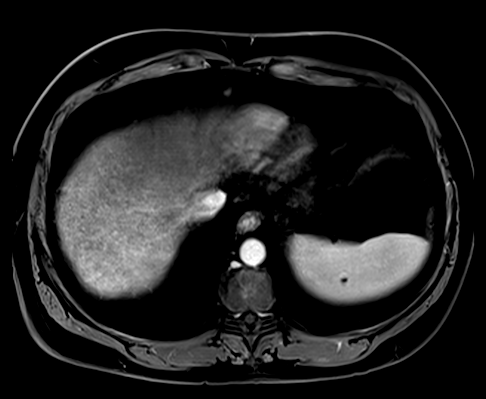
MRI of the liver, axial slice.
T1 fat-sat after contrast, delayed phase.
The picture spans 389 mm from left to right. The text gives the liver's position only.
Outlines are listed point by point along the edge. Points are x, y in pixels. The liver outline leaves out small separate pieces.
The liver's border passes through 175,110 209,110 227,114 235,121 241,131 238,143 227,168 226,175 218,184 217,191 211,202 198,216 187,233 177,254 169,263 157,291 137,300 107,299 93,290 81,279 74,267 63,255 60,247 60,204 62,202 63,179 80,157 102,135 107,135 135,123 143,122.